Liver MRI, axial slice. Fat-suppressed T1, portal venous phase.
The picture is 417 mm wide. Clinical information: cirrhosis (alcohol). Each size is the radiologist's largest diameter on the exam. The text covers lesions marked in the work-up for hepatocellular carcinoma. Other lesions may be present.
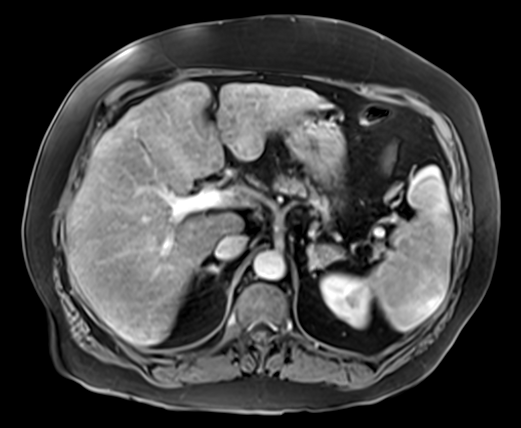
Description: A 17 mm segment VI lesion is seen. It is about isointense to the liver in the portal venous phase. This slice passes off its center. The radiologist also recorded an enhancing capsule in the portal venous phase. Washout in the portal venous phase was recorded for this lesion and is subtle at most on this image. There is a lesion of 25 mm in segment III. It is about isointense to the liver in the portal venous phase. The radiologist also recorded an enhancing capsule in the portal venous phase. Washout in the portal venous phase was recorded for this lesion and is subtle at most on this image.
Impression: Whole exam. The lesion in segment VI: LR-5, HCC by imaging. The lesion in segment III: LR-5, HCC by imaging.